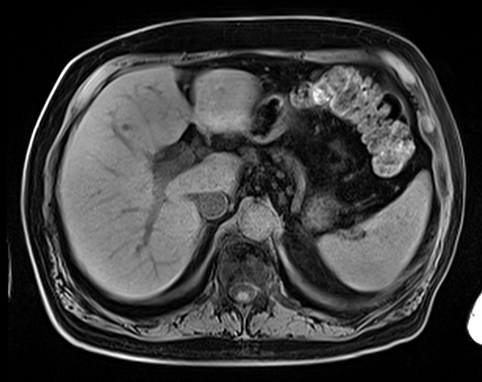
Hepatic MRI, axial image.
Pre-contrast T1 with fat suppression.
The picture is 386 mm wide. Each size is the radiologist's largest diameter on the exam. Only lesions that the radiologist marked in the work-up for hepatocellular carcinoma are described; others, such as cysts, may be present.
- Findings: A 62 mm observation in segments 2 and 3 is seen. It has low signal on pre-contrast T1.
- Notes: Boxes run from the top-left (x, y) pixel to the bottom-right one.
- Position: Bounding box of the observation: (199, 72) to (266, 113).
- Impression: On the whole exam it was read as LR-5 (definitely HCC). Diagnosed as hepatocellular carcinoma on imaging.